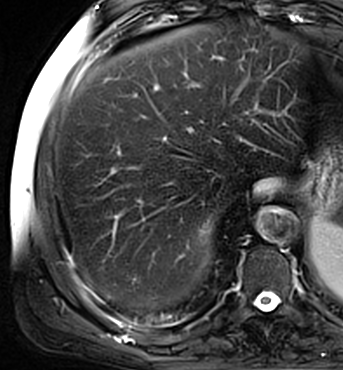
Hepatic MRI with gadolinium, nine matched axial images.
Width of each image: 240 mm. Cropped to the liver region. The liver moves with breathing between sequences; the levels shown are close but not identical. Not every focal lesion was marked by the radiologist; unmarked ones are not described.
(1/9) Fat-suppressed T2.
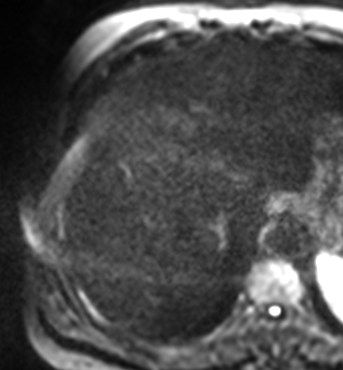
(2/9) DWI at high b-value (b = 800 s/mm²).
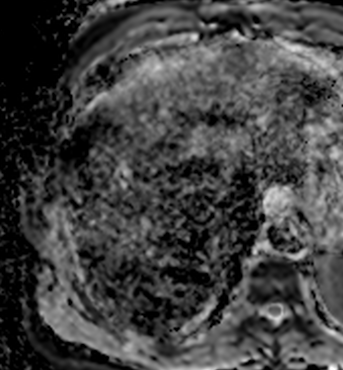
(3/9) ADC map.
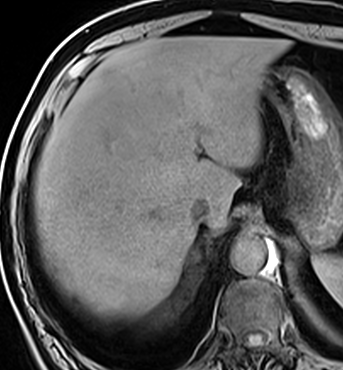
(4/9) Unenhanced T1 fat-sat.
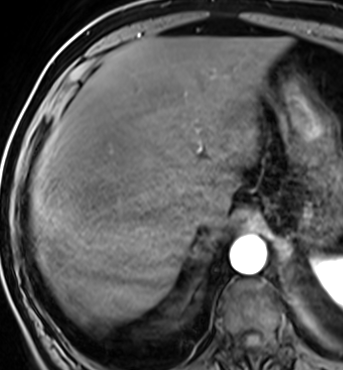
(5/9) First of three arterial acquisitions.
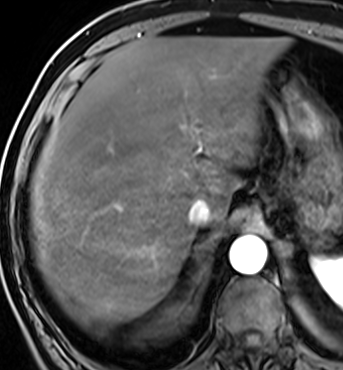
(6/9) Second of three arterial acquisitions.
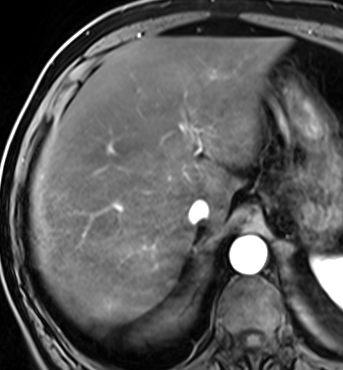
(7/9) Arterial phase, third of three in one breath-hold.
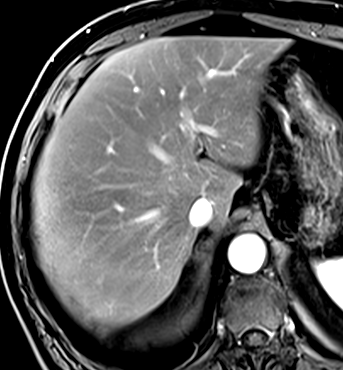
(8/9) T1 fat-sat after contrast, portal venous phase.
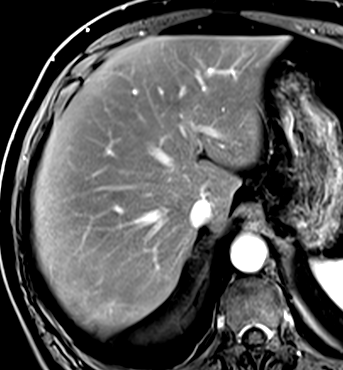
(9/9) T1 fat-sat after contrast, delayed phase.
Impression: No HCC was found on this exam. Known cirrhosis.